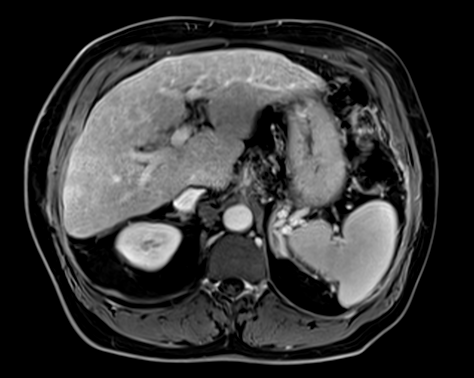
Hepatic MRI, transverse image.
T1 fat-sat after contrast, delayed phase.
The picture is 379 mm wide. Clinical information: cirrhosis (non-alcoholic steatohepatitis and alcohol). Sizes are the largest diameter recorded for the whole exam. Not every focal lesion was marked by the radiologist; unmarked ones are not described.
Description: There is a 6.3 cm lesion in segments V, VI, VII and VIII. It does not wash out in the delayed phase and shows no capsule. This slice passes off its center.
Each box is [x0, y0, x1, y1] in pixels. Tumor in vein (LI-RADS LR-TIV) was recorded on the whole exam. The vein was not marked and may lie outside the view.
Bounding box of the lesion: [67, 148, 107, 192].
Impression: Biopsy: hepatocellular carcinoma.